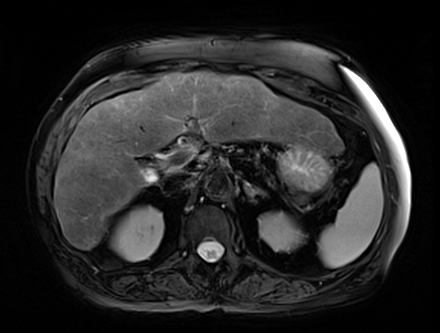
Liver MRI, transverse image.
Fat-suppressed T2.
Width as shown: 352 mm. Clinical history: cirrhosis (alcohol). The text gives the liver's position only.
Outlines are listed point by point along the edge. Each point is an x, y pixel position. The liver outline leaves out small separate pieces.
The outline of the liver runs through (196, 72) (205, 72) (221, 78) (241, 78) (255, 81) (276, 98) (320, 113) (333, 124) (342, 147) (336, 153) (328, 155) (275, 138) (237, 138) (225, 141) (209, 141) (203, 133) (200, 119) (194, 114) (189, 114) (182, 121) (182, 132) (131, 157) (143, 178) (143, 186) (129, 199) (106, 214) (105, 225) (98, 240) (89, 249) (71, 242) (66, 237) (58, 217) (55, 206) (55, 184) (64, 155) (81, 121) (93, 109) (116, 98) (152, 87) (168, 75) (193, 74).